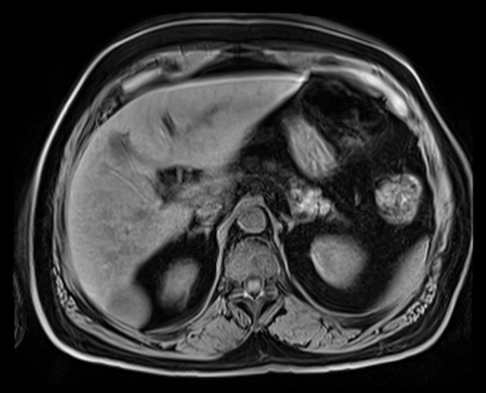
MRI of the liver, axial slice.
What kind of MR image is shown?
Fat-suppressed T1 before contrast.
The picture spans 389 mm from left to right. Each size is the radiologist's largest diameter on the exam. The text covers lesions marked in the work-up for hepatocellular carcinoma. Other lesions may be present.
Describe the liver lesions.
There is a mass of 50 mm in segments 6 and 7. It has low signal on pre-contrast T1. This slice passes off its center.
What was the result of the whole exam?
On the whole exam it was read as LR-5 (definitely HCC). HCC by imaging criteria.